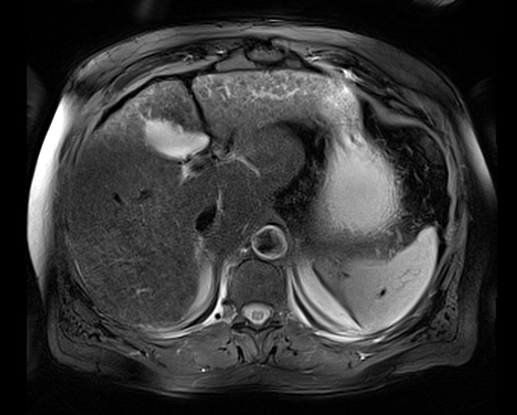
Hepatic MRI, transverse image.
T2 with fat suppression.
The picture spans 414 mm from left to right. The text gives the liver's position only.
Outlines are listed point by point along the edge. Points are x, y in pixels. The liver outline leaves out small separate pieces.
Liver outline: 219,73 295,73 332,81 339,88 325,93 318,101 315,124 298,118 274,118 262,125 289,131 301,143 300,163 264,196 225,250 210,247 222,219 222,209 214,200 203,205 190,223 195,273 189,299 178,311 163,319 131,316 97,291 80,261 71,230 71,201 77,175 91,139 101,127 145,91 175,81 195,107 195,122 184,124 164,113 143,119 140,133 146,154 175,165 174,185 178,189 187,189 211,172 230,166 240,169 257,183 263,166 243,149 243,130 238,125 225,132 217,130 205,98 196,89 199,78.